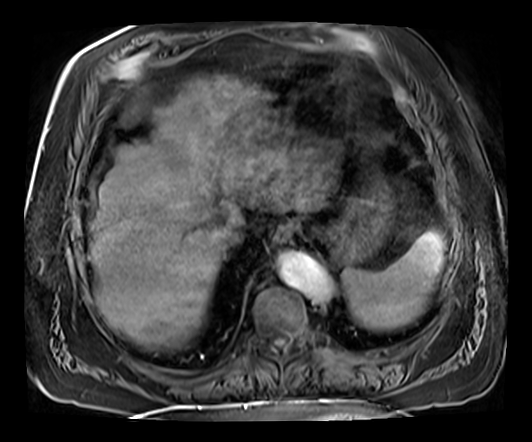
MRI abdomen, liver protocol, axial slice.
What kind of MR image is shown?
Arterial phase T1 with fat suppression.
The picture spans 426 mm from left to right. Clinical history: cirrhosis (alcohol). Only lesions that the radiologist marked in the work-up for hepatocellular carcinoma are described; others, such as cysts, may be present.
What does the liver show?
No hepatocellular carcinoma was diagnosed in this patient.